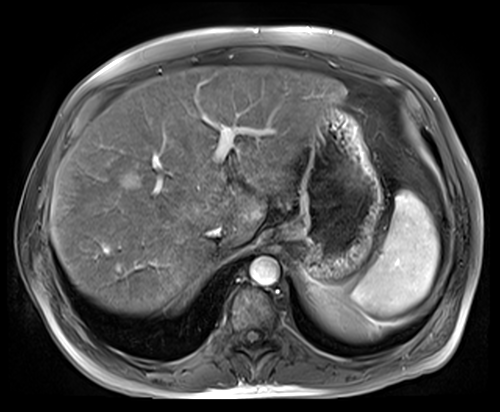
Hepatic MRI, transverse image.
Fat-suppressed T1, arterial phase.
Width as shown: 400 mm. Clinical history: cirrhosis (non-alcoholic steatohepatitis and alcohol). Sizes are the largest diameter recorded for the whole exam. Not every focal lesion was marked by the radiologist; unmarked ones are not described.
- Findings: 17 mm segment VIII lesion. It enhances more than the liver in the arterial phase.